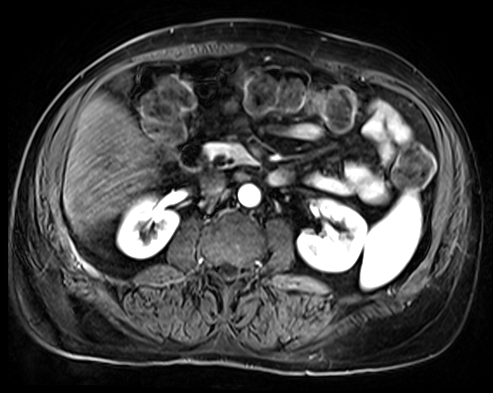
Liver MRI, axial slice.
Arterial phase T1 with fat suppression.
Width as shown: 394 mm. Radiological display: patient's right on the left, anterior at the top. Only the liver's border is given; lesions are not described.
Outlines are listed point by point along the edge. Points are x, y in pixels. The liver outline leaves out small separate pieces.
The outline of the liver runs through (101, 93) (111, 97) (121, 106) (126, 116) (141, 133) (150, 147) (152, 160) (143, 187) (127, 199) (117, 214) (102, 217) (92, 224) (77, 226) (74, 223) (68, 206) (68, 183) (72, 167) (72, 159) (79, 137) (79, 129) (86, 110).